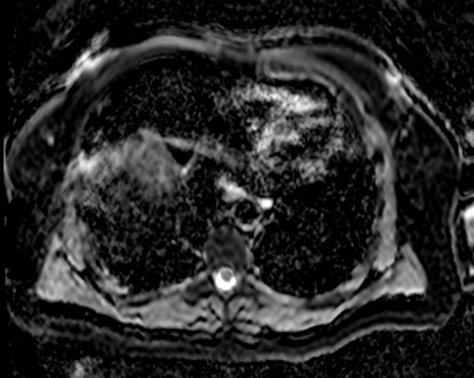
Liver MRI, apparent diffusion coefficient map, series of seven axial images through the liver, cranial to caudal.
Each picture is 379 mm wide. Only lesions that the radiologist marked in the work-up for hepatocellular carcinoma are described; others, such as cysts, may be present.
Image 1
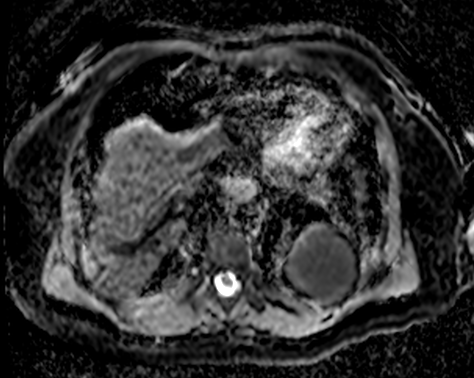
Image 2
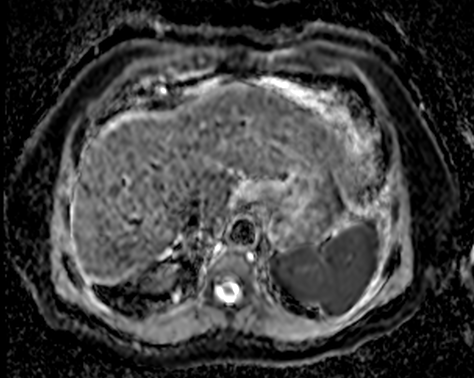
Image 3: A 6.3 cm lesion in segments 5, 6, 7 and 8 is visible on the ADC map.
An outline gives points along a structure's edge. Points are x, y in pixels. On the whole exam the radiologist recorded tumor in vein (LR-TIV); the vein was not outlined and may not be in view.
Outline of the lesion: (85, 198) (95, 204) (101, 231) (101, 235) (91, 242) (80, 240) (74, 229) (74, 206) (77, 201) (82, 201).
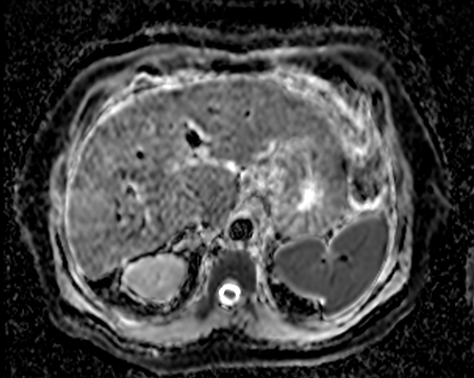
Image 4: The lesion is seen again. The outline of the lesion runs through (75, 173) (81, 173) (96, 190) (105, 191) (112, 201) (114, 209) (114, 225) (111, 229) (94, 231) (82, 240) (71, 239) (68, 223) (72, 180).
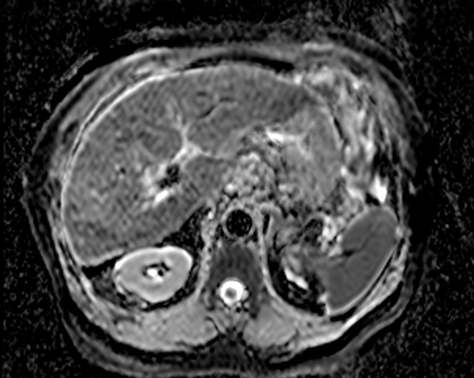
Image 5: The lesion is seen again. Outline of the lesion: (75, 184) (90, 188) (99, 199) (104, 199) (110, 204) (114, 210) (112, 215) (104, 220) (96, 220) (94, 222) (76, 222) (69, 210) (69, 197).
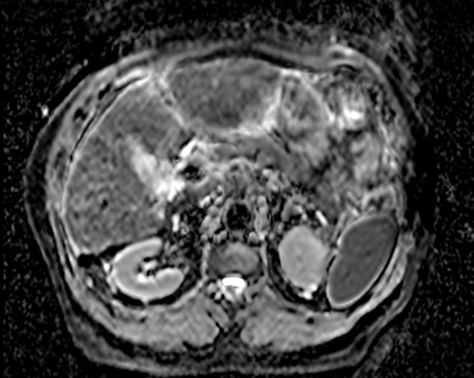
Image 6
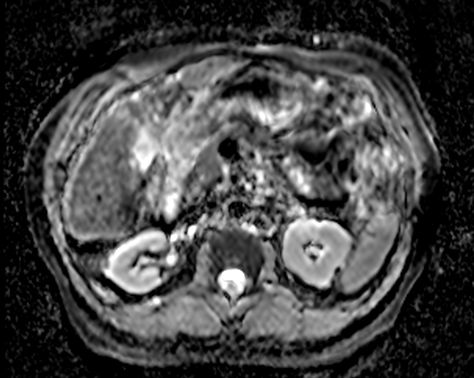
Image 7
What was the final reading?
Marked on the whole exam (one): 6.3 cm lesion in segments 5, 6, 7 and 8, biopsy-proven HCC. The liver is cirrhotic. The radiologist recorded extensive cirrhotic distortion, a nodular contour and varices as a sign of portal hypertension.